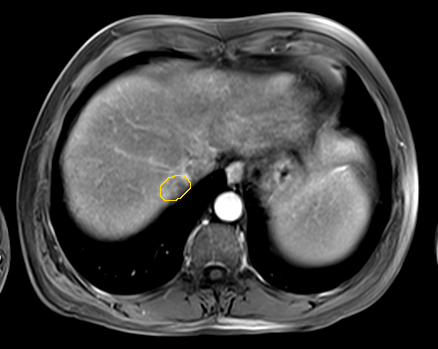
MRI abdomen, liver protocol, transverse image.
Delayed phase T1 with fat suppression.
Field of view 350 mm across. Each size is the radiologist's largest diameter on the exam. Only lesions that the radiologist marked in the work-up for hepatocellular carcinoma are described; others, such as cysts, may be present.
Findings: Lesion of 32 mm in segment VII. It shows washout in the delayed phase and has an enhancing capsule. It is cut away from its widest part here.
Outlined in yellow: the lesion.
Impression: Reading of the full exam: LR-5, definitely HCC. Biopsy: moderately differentiated hepatocellular carcinoma.